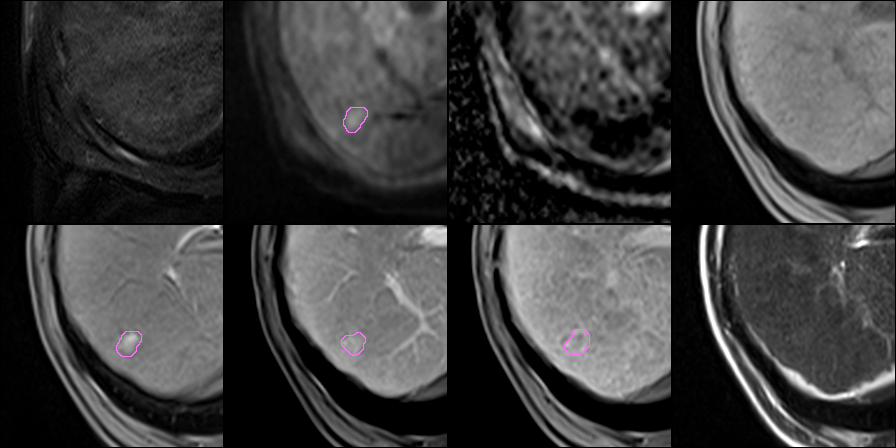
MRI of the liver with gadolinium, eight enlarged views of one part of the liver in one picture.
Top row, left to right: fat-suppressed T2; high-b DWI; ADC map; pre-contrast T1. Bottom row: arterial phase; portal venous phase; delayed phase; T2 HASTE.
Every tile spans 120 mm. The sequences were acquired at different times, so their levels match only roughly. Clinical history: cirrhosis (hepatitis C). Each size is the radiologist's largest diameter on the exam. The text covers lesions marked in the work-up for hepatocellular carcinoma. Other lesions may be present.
There is a 15 mm segment 7 lesion. It is brighter than the liver on high b-value diffusion. It enhances more than the liver in the arterial phase. It remains hyperintense to the liver in the portal venous phase without washout. It is partly darker than the liver in the delayed phase (subtle washout) and has an enhancing capsule. It is not visible on pre-contrast T1.
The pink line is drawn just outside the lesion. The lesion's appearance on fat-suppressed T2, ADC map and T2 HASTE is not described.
Major LI-RADS features recorded: arterial phase hyperenhancement, washout and an enhancing capsule. LI-RADS LR-5. HCC by imaging criteria.